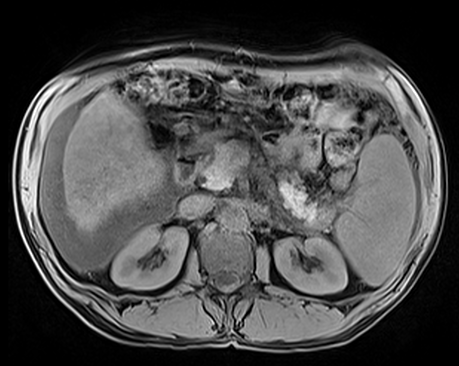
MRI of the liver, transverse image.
Fat-suppressed T1 before contrast.
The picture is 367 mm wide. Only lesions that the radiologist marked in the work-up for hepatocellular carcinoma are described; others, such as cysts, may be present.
Reading: A 1.8 cm nodule in segment 5 is seen. It is mildly hyperintense on pre-contrast T1. This slice passes off its center.
Summary: With all sequences, the radiologist's category is LI-RADS LR-5. HCC by imaging criteria.